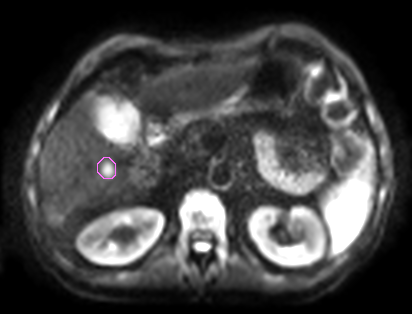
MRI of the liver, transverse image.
DWI at high b-value (b = 800).
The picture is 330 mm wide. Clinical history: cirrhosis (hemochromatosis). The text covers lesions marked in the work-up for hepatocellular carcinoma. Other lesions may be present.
{"findings": "This image shows a 15 mm segment V lesion. It is much brighter than the liver on high b-value diffusion.",
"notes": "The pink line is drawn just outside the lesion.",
"impression": "On the whole exam it was read as LR-4, probably HCC. Tissue diagnosis: moderately differentiated HCC."}